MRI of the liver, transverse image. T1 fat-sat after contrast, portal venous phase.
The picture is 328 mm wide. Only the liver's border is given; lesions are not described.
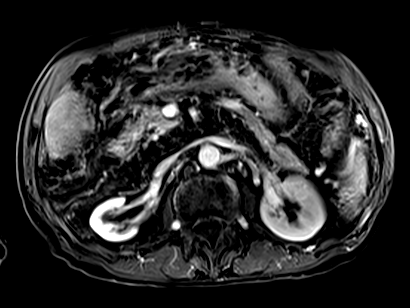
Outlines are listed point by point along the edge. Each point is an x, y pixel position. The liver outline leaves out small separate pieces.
Liver outline: 68,81 71,81 73,88 80,96 87,118 87,126 80,137 67,150 59,154 51,154 45,137 47,130 47,117 54,101.